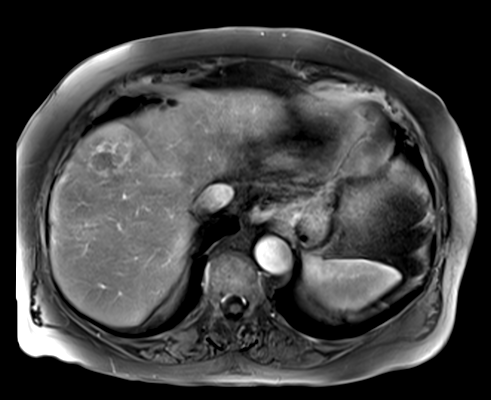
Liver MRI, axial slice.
T1 fat-sat after contrast, portal venous phase.
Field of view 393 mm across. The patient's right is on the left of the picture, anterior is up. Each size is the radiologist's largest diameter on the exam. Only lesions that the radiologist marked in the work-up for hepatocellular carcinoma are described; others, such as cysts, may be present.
Description: There is a 5.7 cm segment VIII lesion. It is about isointense to the liver in the portal venous phase. The radiologist also recorded an enhancing capsule in the portal venous phase. Washout in the portal venous phase was recorded for this lesion and is subtle at most on this image.
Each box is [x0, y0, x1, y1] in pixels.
Bounding box of the lesion: [87, 129, 137, 177].